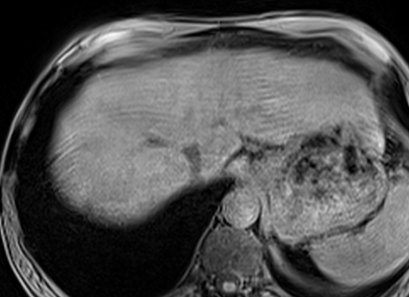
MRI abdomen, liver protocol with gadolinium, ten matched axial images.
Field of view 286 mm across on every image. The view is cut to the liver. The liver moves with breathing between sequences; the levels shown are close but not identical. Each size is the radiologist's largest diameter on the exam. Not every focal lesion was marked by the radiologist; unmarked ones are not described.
(1/10) Unenhanced T1 fat-sat. The lesion of 1.7 cm in segment 8 has no correlate on pre-contrast T1.
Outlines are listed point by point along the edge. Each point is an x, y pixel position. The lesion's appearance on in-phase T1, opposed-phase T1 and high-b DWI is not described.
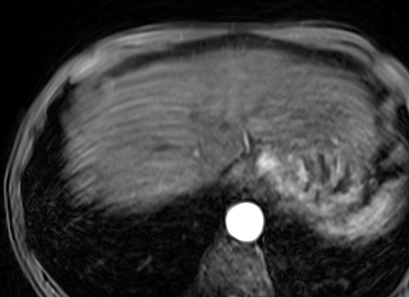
(2/10) First of three arterial acquisitions. The lesion is brighter than the liver in the arterial phase. Outline of the lesion: 110,80 113,81 111,93 106,95 102,84.
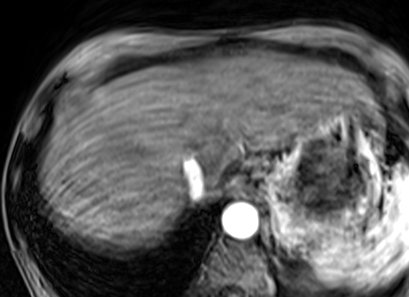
(3/10) Arterial phase, second of three in one breath-hold.
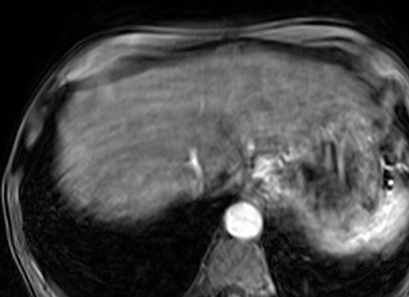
(4/10) Arterial phase, third of three in one breath-hold.
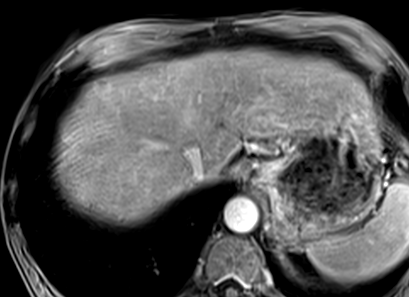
(5/10) Portal venous phase T1 with fat suppression. The lesion shows subtle washout in the portal venous phase. Outline of the lesion: 102,80 107,82 109,88 106,93 98,93 94,89 94,84.
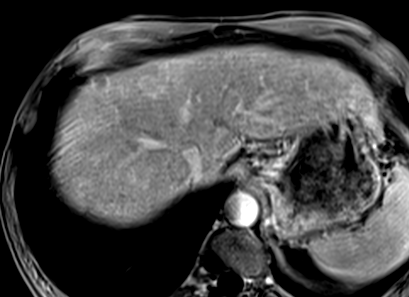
(6/10) Fat-suppressed T1, delayed phase. The lesion shows washout in the delayed phase. Outline of the lesion: 97,74 102,74 107,77 109,88 104,93 98,91 93,86 93,76.
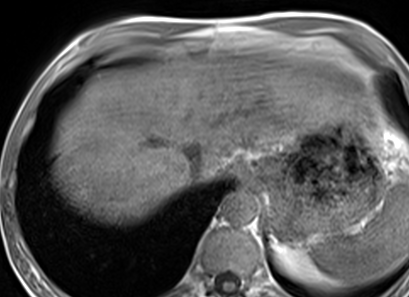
(7/10) In-phase T1.
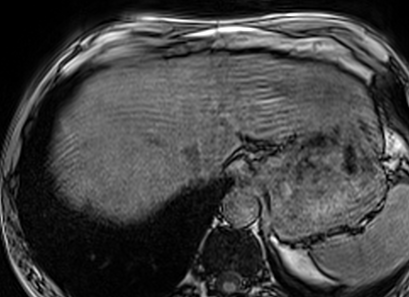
(8/10) T1 out-of-phase.
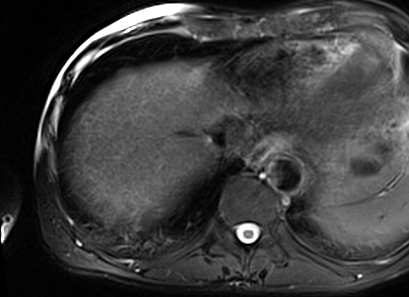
(9/10) Fat-suppressed T2. The lesion cannot be told from the liver on T2.
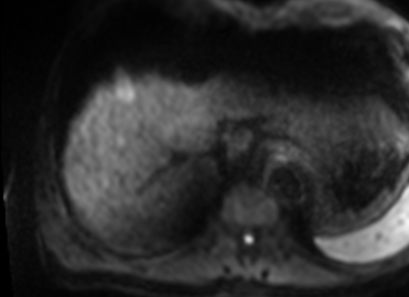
(10/10) Diffusion-weighted, high b-value, b800.
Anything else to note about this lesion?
The radiologist also recorded an enhancing capsule. It is cut away from its widest part on these views.
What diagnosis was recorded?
1.7 cm segment 8 lesion. LR-5, definitely HCC. Diagnosed as hepatocellular carcinoma on imaging.